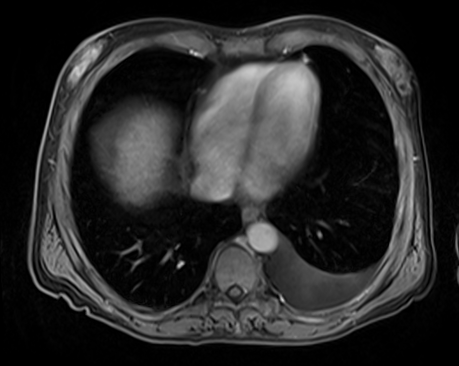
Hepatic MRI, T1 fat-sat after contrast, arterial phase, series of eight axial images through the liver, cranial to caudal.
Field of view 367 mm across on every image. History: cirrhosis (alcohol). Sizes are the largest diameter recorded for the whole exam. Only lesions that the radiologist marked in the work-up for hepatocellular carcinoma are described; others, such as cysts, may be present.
(1/8)
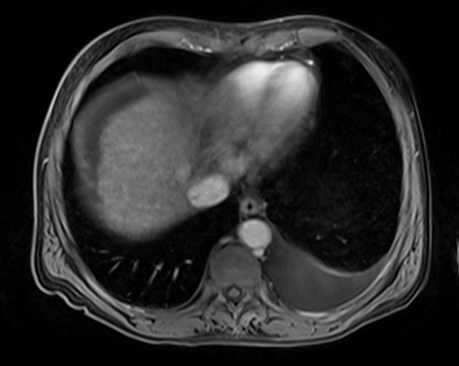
(2/8) A 16 mm segment 8 lesion is brighter than the liver in the arterial phase.
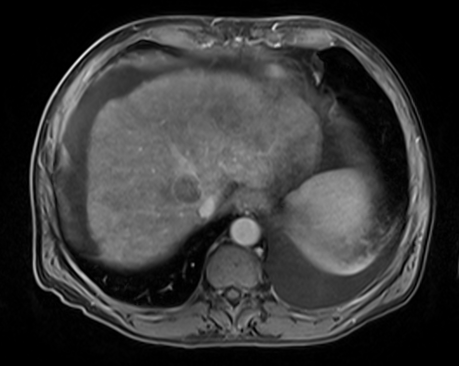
(3/8) A 28 mm segment 8 lesion is darker than the liver in the arterial phase.
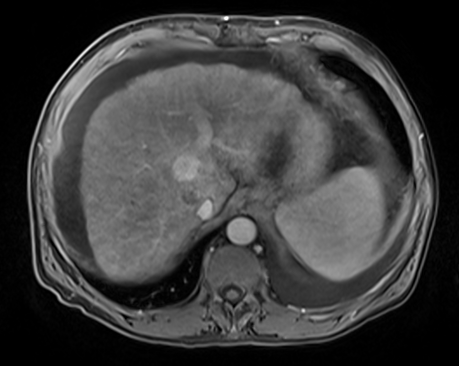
(4/8) A 24 mm lesion in segment 8 is hyperintense in the arterial phase. The 28 mm lesion in segment 8 is seen again.
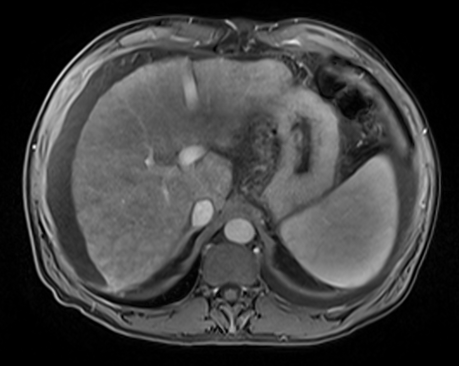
(5/8)
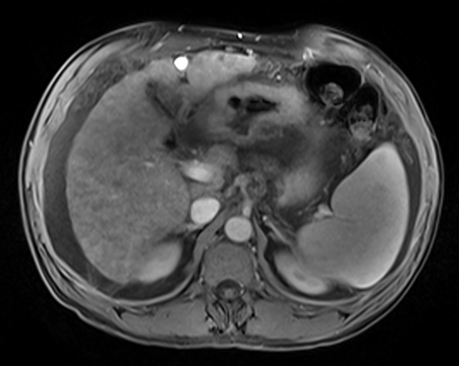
(6/8)
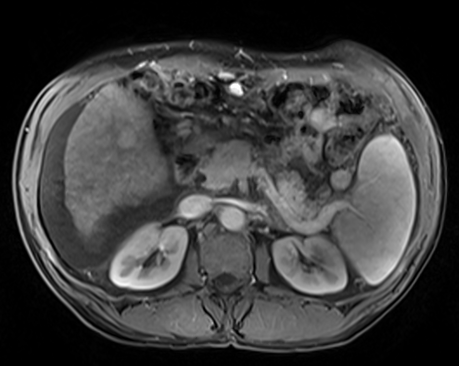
(7/8) An 18 mm lesion in segment 5 is brighter than the liver in the arterial phase.
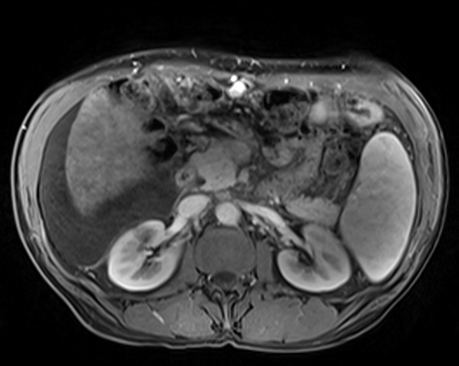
(8/8)
Conclusion: Marked on the whole exam (four): 16 mm segment 8 lesion, LR-5, HCC by imaging; lesion of 24 mm in segment 8, LR-5, biopsy-proven HCC; 28 mm segment 8 lesion, LR-5, biopsy-proven HCC; lesion of 18 mm in segment 5, LR-5, HCC by imaging. Multiple tumors, beyond early stage by the Barcelona criteria. The radiologist recorded moderate cirrhotic distortion, a nodular contour and varices as a sign of portal hypertension.